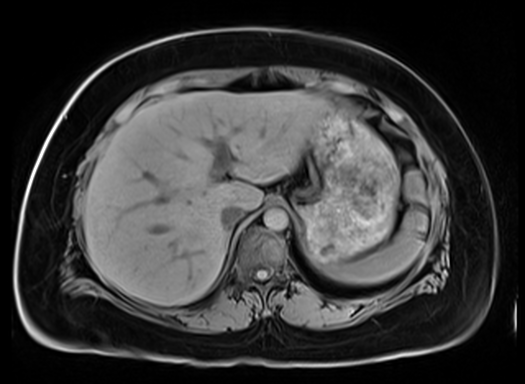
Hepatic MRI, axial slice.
Fat-suppressed T1 before contrast.
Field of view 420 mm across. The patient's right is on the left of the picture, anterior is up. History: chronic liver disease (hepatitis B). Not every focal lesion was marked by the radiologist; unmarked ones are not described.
- Findings: 21 mm segment 7 lesion. It is darker than the liver on pre-contrast T1. It is cut away from its widest part here.
- Impression: With all sequences, the radiologist's category is LR-5, definitely HCC. Tissue diagnosis: well differentiated HCC.